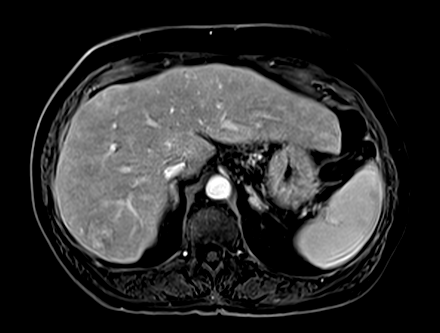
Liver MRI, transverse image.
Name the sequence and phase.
Portal venous phase T1 with fat suppression.
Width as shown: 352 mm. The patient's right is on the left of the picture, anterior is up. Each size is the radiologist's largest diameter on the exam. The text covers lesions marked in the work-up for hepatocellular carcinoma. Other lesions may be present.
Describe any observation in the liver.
A 30 mm lesion in segment 7 is seen. It has nearly the same signal as the liver in the portal venous phase. It is cut away from its widest part here. The radiologist also recorded an enhancing capsule in the portal venous phase. Washout in the portal venous phase was recorded for this lesion and is subtle at most on this image.
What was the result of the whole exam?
With all sequences, the radiologist's category is LR-5 (definitely HCC). HCC by imaging criteria.